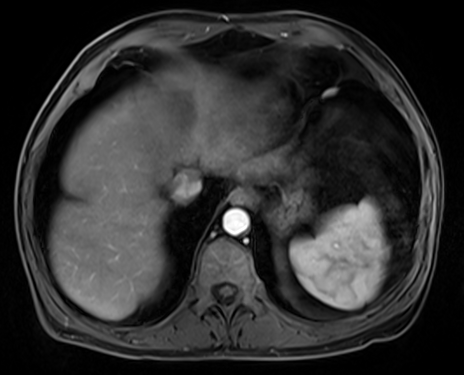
Hepatic MRI, transverse image.
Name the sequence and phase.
Arterial phase T1 with fat suppression.
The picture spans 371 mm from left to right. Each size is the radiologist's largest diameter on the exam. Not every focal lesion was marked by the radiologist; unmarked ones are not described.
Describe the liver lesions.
No HCC was found on this exam. Known cirrhosis.